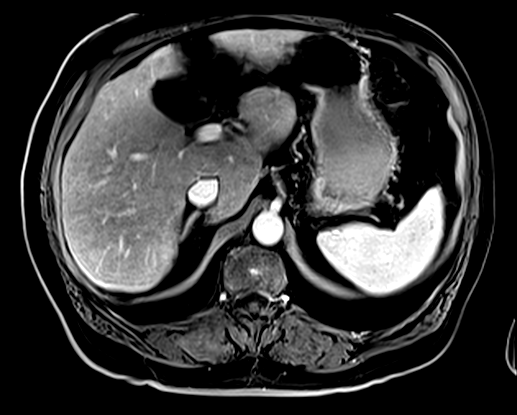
MRI abdomen, liver protocol, transverse image.
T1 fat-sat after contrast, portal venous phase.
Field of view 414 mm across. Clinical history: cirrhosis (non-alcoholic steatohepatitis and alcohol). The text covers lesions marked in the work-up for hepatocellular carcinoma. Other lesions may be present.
{"findings": "A 12 mm observation in segment 3 is seen. It shows washout in the portal venous phase and shows no capsule."}